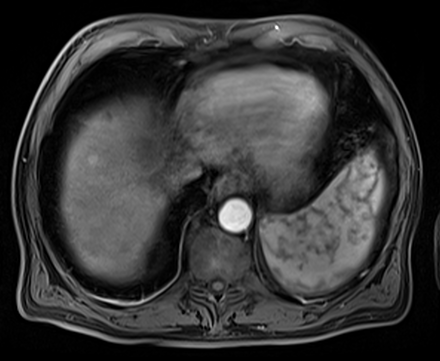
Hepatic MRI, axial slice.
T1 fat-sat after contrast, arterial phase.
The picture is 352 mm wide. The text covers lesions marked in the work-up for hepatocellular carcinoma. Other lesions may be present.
Description: A 9 mm lesion in segment 8 is seen. It enhances more than the liver in the arterial phase.
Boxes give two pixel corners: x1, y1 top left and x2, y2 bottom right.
Position of the lesion: x1=89 y1=154 x2=98 y2=163.
Conclusion: With all sequences, the radiologist's category is LR-4 (probably HCC). Recorded as a presumed dysplastic nodule; not diagnosed as HCC.